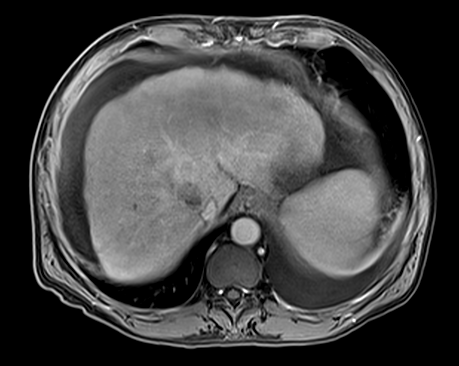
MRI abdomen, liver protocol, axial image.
Portal venous phase T1 with fat suppression.
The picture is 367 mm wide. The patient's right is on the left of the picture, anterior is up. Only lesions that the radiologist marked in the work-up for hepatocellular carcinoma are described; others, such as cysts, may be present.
Reading: Observation of 24 mm in segment 8. It has nearly the same signal as the liver in the portal venous phase and has an enhancing capsule. The radiologist also recorded washout in the portal venous phase, which is at most subtle on this image. Observation of 28 mm in segment 8. It is darker than the liver in the portal venous phase. An enhancing capsule in the portal venous phase was recorded for this lesion.
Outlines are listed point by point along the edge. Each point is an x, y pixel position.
The outline of the 24 mm observation in segment 8 runs through 181,160 191,160 197,164 196,175 191,180 178,180 176,178 175,169. The outline of the 28 mm observation in segment 8 runs through 188,184 195,185 202,193 203,205 200,211 189,209 178,198 179,190.
Impression: Whole exam. The 24 mm observation in segment 8: LR-5, biopsy-proven HCC. The 28 mm observation in segment 8: LR-5, biopsy-proven HCC.